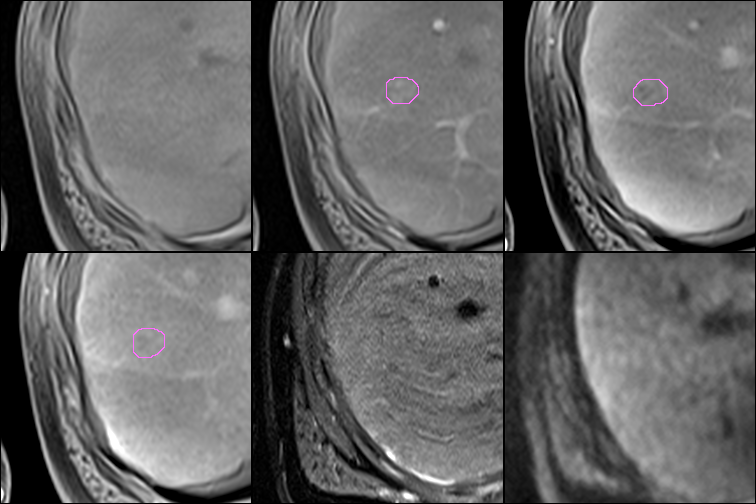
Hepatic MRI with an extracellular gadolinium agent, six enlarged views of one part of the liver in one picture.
Tiles from left to right. Upper row: pre-contrast T1; arterial phase; portal venous phase. Lower row: delayed phase; fat-suppressed T2; high-b DWI.
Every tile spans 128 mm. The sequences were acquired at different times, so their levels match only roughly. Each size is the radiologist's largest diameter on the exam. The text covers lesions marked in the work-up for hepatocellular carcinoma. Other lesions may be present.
FINDINGS: An 18 mm lesion in segment 7 is seen. It is brighter than the liver in the arterial phase. It is partly darker than the liver in the portal venous phase (subtle washout). It is partly darker than the liver in the delayed phase (subtle washout). It is not visible on pre-contrast T1, on T2 or on high b-value diffusion. The radiologist also recorded an enhancing capsule.
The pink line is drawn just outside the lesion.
IMPRESSION: 18 mm lesion in segment 7. LR-5, definitely HCC. HCC by imaging criteria.